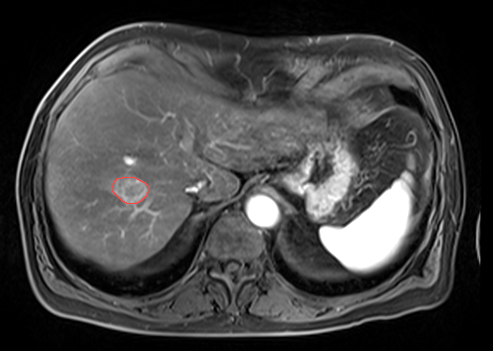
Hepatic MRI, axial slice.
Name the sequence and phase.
Arterial phase T1 with fat suppression.
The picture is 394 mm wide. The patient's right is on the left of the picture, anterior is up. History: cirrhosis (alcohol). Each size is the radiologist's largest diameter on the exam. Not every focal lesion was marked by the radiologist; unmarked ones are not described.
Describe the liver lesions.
There is a mass of 30 mm in segment 7. It enhances more than the liver in the arterial phase.
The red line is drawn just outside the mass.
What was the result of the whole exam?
With all sequences, the radiologist's category is LI-RADS category LR-5 (definitely HCC). Biopsy: poorly differentiated hepatocellular carcinoma.